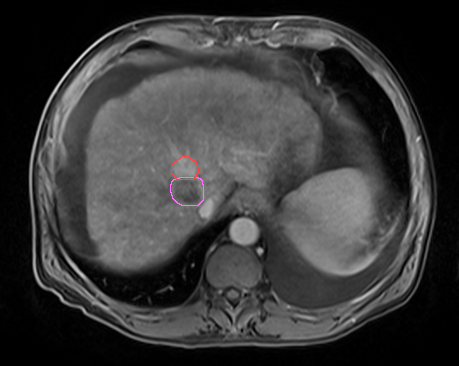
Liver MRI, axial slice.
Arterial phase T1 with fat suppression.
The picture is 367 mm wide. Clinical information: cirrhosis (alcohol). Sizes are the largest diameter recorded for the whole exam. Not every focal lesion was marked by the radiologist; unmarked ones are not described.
{"findings": "28 mm segment 8 lesion. It is darker than the liver in the arterial phase. Arterial phase hyperenhancement was recorded for this lesion but is not obvious on this image. There is a 24 mm segment 8 lesion. It is hyperintense in the arterial phase.",
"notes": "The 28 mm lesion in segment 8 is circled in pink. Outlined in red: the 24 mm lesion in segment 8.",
"impression": "Whole exam. The 28 mm lesion in segment 8: LR-5, biopsy-proven HCC. The 24 mm lesion in segment 8: LR-5, biopsy-proven HCC."}